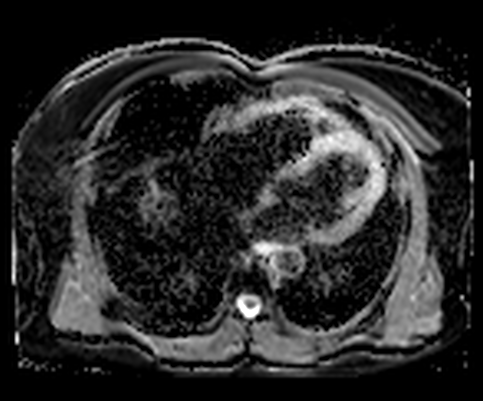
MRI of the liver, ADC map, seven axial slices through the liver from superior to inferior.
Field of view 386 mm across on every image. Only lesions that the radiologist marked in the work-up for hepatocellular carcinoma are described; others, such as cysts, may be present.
(1/7)
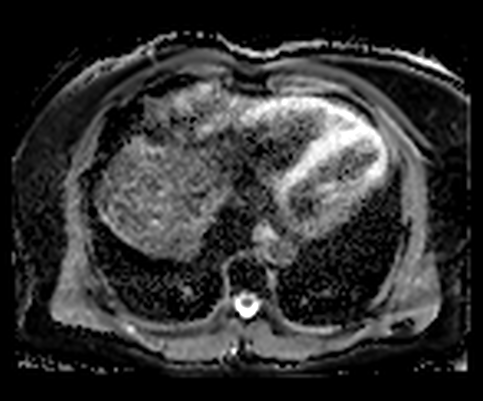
(2/7)
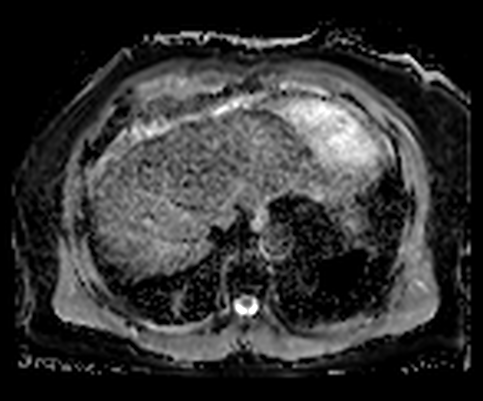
(3/7)
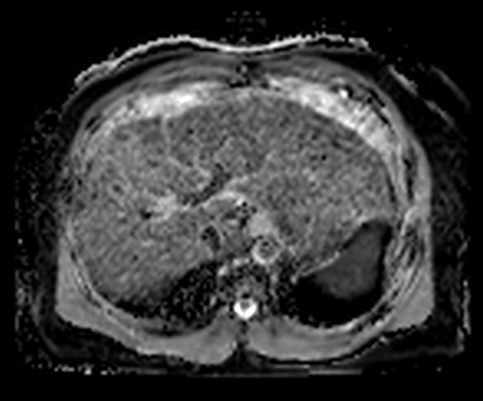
(4/7)
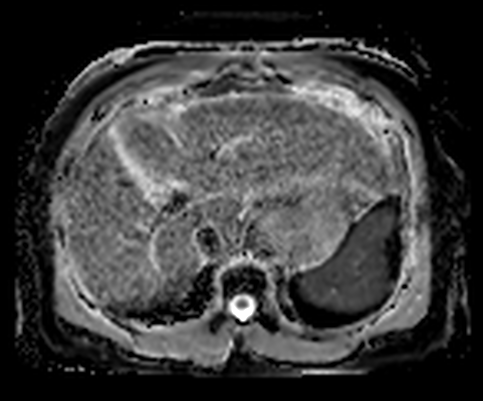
(5/7)
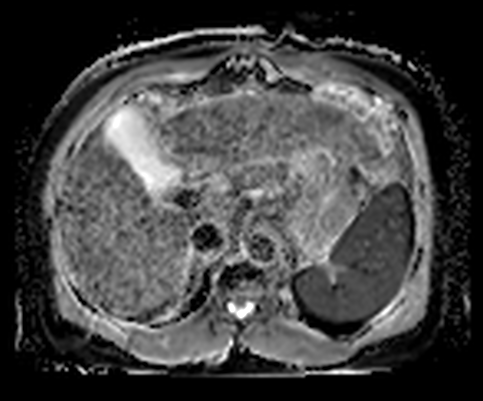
(6/7)
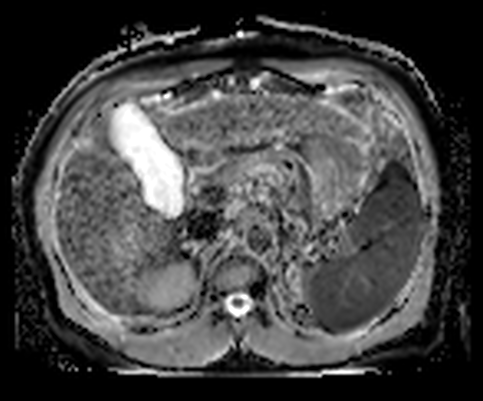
(7/7)
Conclusion: No hepatocellular carcinoma was diagnosed in this patient. Background: cirrhosis.